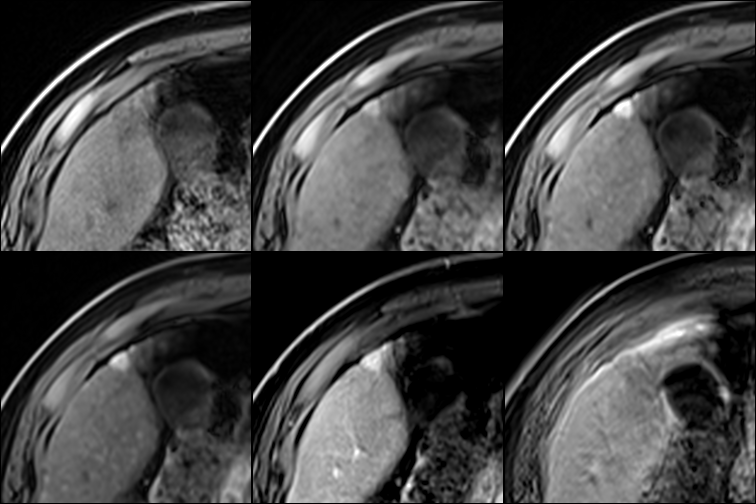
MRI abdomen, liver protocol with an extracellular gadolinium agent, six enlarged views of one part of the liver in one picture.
Tiles from left to right. Upper row: pre-contrast T1; first of three arterial acquisitions; second of three arterial acquisitions. Lower row: arterial phase, third of three in one breath-hold; portal venous phase; delayed phase.
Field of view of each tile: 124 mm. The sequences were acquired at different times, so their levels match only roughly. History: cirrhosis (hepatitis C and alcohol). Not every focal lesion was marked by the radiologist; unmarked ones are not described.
Description: There is a 12 mm lesion in segment 5. It enhances more than the liver in the arterial phase. It is brighter than the liver in the portal venous phase and has no enhancing capsule. It has nearly the same signal as the liver in the delayed phase. It cannot be told from the liver on pre-contrast T1. Washout in the portal venous phase was recorded for this lesion but is not obvious on these views.
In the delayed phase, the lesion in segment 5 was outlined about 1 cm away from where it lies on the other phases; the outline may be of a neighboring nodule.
Summary: 12 mm segment 5 lesion. Major LI-RADS features recorded: arterial phase hyperenhancement and washout. LR-5, definitely HCC. Diagnosed as hepatocellular carcinoma on imaging.